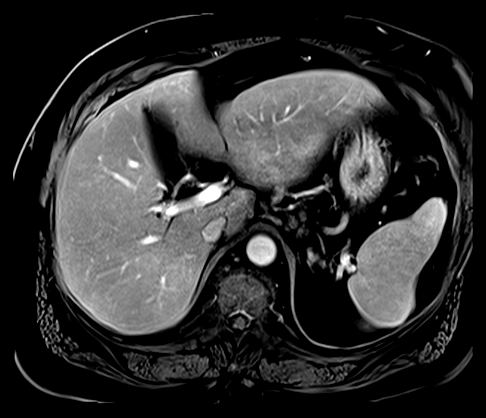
MRI abdomen, liver protocol, axial slice.
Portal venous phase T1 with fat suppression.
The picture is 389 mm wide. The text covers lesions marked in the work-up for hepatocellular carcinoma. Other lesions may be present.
- Impression: No hepatocellular carcinoma was diagnosed in this patient. Chronic liver disease without cirrhosis.
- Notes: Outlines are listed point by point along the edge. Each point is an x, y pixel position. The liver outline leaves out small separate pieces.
Liver outline: 188,72 193,74 203,117 214,126 221,150 190,143 179,132 176,116 171,109 145,104 141,108 143,135 159,186 159,197 144,205 140,212 165,220 159,231 159,240 163,242 177,219 203,212 224,197 229,197 233,191 244,193 249,198 232,233 228,231 230,217 223,212 200,228 199,236 208,248 203,254 189,293 177,310 157,324 138,328 125,327 100,316 84,304 68,284 60,244 60,188 66,165 75,147 105,110 154,83. A separate part of the liver in this plane: 313,72 339,72 349,77 357,78 373,86 380,95 367,103 357,106 325,129 321,133 313,149 307,155 306,159 291,177 279,181 265,181 252,177 233,158 228,136 224,129 224,123 221,119 222,110 237,96 251,89 253,86 267,81 276,80 278,78 295,77 297,75 310,74.